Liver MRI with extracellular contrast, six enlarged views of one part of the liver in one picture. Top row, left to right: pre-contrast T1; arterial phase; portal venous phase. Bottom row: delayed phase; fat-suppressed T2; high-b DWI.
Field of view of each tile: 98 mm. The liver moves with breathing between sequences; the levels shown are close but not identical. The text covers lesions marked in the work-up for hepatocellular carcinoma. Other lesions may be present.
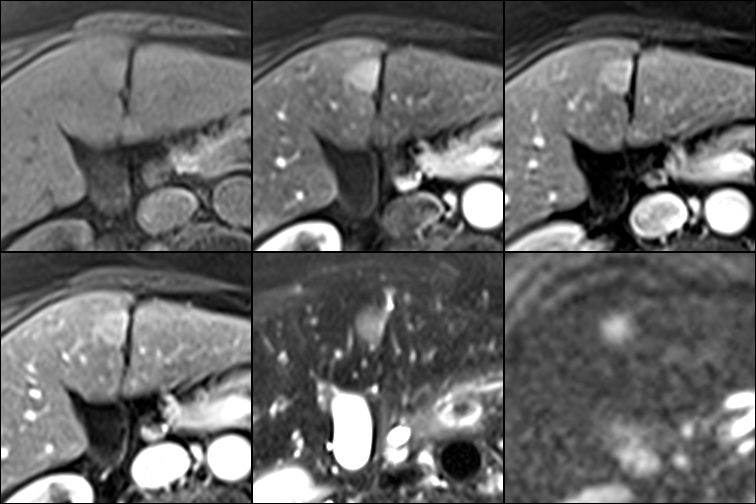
This image shows an observation of 14 mm in segment IV. It is slightly brighter than the liver on pre-contrast T1. It shows arterial phase hyperenhancement. It is brighter than the liver in the portal venous phase and has an enhancing capsule. It is brighter than the liver in the delayed phase. It is brighter than the liver on T2. It is markedly hyperintense on high b-value diffusion. Washout was recorded for this lesion but is not obvious on these views. LI-RADS category LR-5 (definitely HCC). Tissue diagnosis: well differentiated HCC.